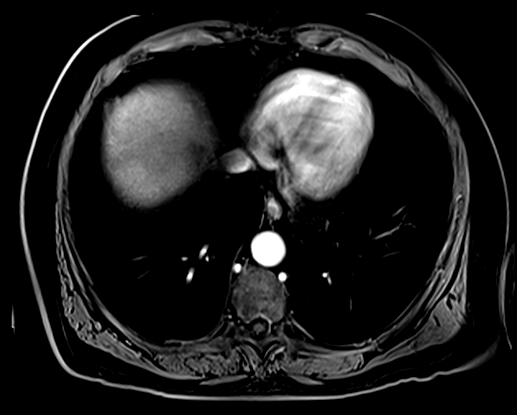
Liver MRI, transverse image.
Portal venous phase T1 with fat suppression.
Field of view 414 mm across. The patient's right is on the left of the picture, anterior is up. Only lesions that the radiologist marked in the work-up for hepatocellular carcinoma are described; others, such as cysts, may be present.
This image shows a 1.9 cm segment VIII lesion. It is brighter than the liver in the portal venous phase and has no enhancing capsule. It is cut away from its widest part here. The radiologist also recorded washout in the portal venous phase, which is hard to see on this image.
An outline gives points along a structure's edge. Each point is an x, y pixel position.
The outline of the lesion runs through 132,164 137,164 140,167 142,176 136,176 130,173 128,168. On the whole exam it was read as LR-4 (probably HCC). Recorded as a presumed dysplastic nodule; not diagnosed as HCC.